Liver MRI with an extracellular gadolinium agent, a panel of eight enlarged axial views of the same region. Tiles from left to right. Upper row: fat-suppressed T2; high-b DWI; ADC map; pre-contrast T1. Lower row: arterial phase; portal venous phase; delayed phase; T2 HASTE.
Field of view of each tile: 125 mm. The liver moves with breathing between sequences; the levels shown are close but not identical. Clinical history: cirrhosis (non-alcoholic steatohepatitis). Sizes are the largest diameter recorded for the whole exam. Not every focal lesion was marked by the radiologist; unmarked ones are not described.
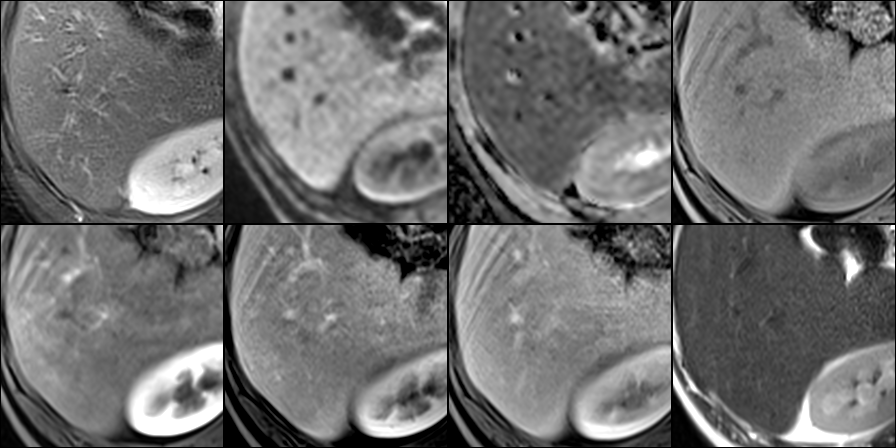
Summary: This patient had no HCC.